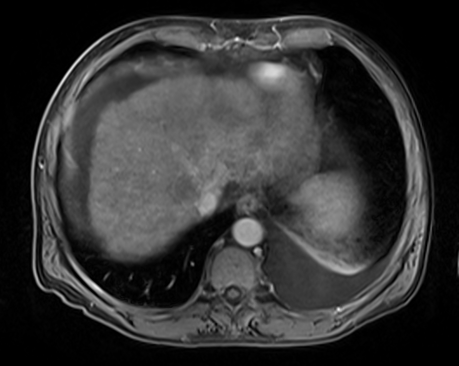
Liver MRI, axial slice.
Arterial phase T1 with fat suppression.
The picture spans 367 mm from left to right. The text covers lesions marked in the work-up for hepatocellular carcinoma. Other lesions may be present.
Description: This image shows a 28 mm observation in segment VIII. It is darker than the liver in the arterial phase. The radiologist also recorded arterial phase hyperenhancement, which is hard to see on this image.
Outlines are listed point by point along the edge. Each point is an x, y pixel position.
The outline of the observation runs through 185,175 194,175 200,184 200,197 196,202 185,203 175,193 174,187 178,178.